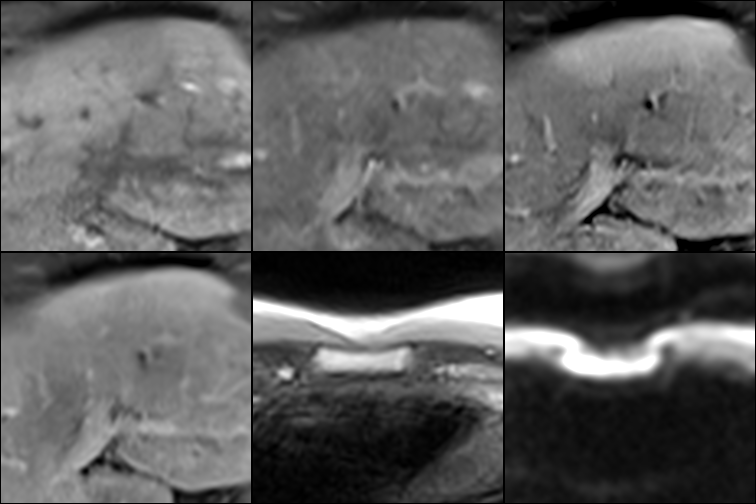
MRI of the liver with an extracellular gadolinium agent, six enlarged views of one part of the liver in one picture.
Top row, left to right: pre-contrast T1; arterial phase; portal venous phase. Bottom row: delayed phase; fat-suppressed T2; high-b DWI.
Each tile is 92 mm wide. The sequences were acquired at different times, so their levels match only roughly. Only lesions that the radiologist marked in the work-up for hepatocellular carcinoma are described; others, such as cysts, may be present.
No hepatocellular carcinoma was diagnosed in this patient. Background: cirrhosis.